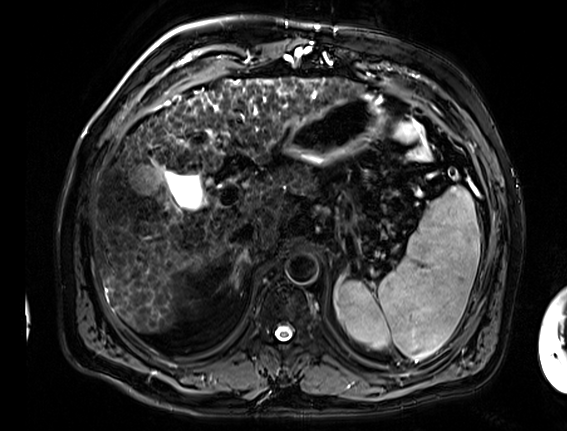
Hepatic MRI, axial image.
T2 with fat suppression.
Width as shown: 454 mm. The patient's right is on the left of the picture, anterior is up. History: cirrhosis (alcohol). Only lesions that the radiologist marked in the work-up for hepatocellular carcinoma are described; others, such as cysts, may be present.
A 48 mm segment 5 lesion is seen. It is brighter than the liver on T2. This slice passes off its center.
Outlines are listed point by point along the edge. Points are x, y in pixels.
The outline of the lesion runs through (141, 165) (147, 165) (151, 168) (155, 168) (160, 172) (160, 185) (153, 194) (139, 193) (132, 186) (129, 180) (132, 171). With all sequences, the radiologist's category is LR-5, definitely HCC. Biopsy showed well differentiated hepatocellular carcinoma.